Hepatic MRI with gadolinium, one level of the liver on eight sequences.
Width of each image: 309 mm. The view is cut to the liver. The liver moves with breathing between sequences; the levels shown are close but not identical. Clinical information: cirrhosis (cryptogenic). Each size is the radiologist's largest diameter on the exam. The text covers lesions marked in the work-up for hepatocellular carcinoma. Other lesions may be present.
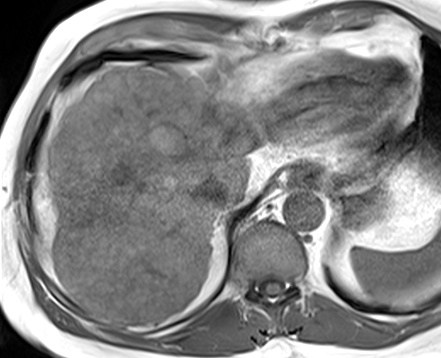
Image 1: T1 in-phase.
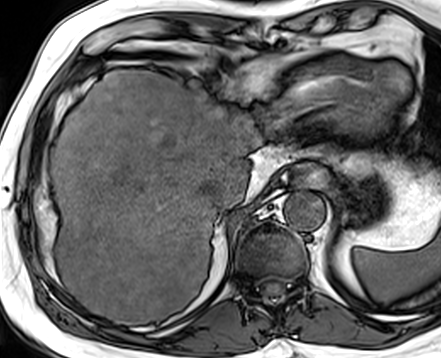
Image 2: T1 out-of-phase.
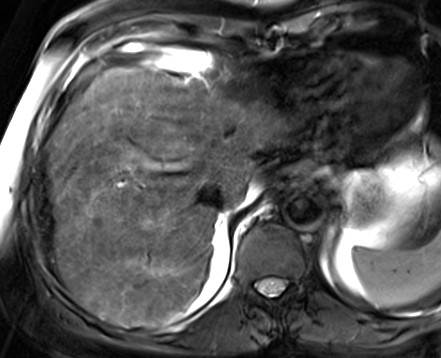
Image 3: T2 with fat suppression. The 31 mm lesion in segment IV is not visible on T2.
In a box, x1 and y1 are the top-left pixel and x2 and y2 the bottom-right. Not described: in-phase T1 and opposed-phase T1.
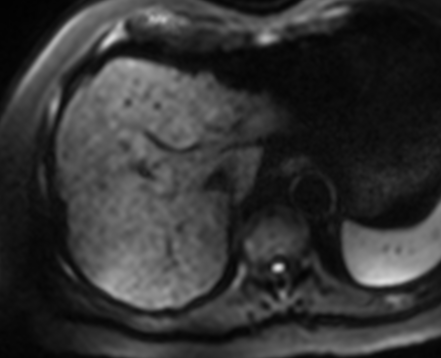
Image 4: Diffusion-weighted, high b-value (b = 800 s/mm²). The lesion has no correlate on high b-value diffusion.
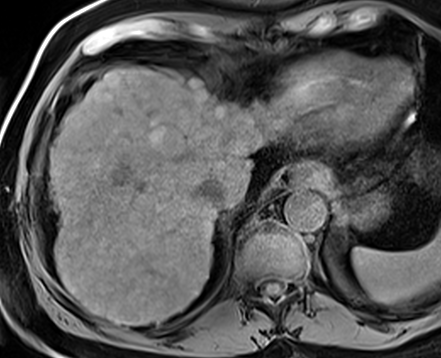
Image 5: Pre-contrast T1 with fat suppression. The lesion has nearly the same signal as the liver on pre-contrast T1. Position of the lesion: x1=150 y1=123 x2=186 y2=156.
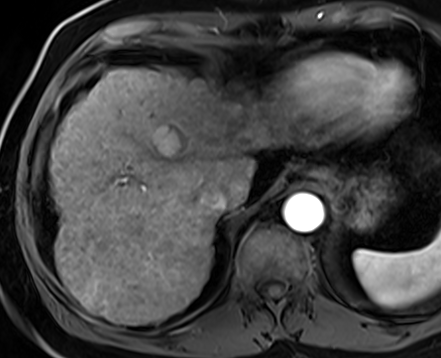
Image 6: Arterial phase T1 with fat suppression. The lesion shows arterial phase hyperenhancement. Bounding box of the lesion: x1=152 y1=121 x2=189 y2=157.
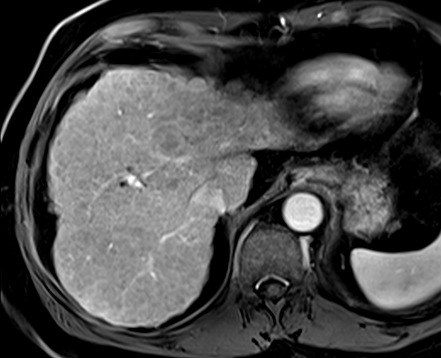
Image 7: Portal venous phase T1 with fat suppression. The lesion is darker than the liver in the portal venous phase (washout) and is bordered by an enhancing capsule. Bounding box of the lesion: x1=152 y1=123 x2=188 y2=157.
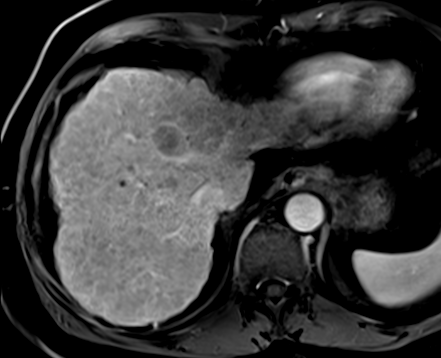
Image 8: Delayed phase T1 with fat suppression. The lesion is darker than the liver in the delayed phase (washout) and is bordered by an enhancing capsule. Bounding box of the lesion: x1=152 y1=123 x2=190 y2=159.
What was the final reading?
31 mm segment IV lesion. Also recorded: fat in the lesion. LR-5, definitely HCC. HCC by imaging criteria.